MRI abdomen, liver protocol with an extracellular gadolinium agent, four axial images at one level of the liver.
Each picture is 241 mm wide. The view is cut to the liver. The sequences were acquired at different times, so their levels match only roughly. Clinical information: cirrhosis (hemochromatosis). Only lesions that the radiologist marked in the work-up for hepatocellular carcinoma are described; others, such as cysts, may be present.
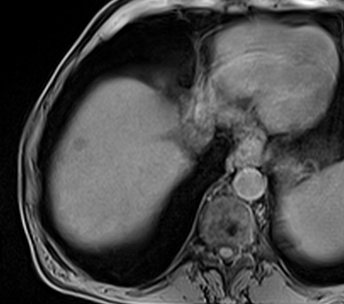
1. Unenhanced T1 fat-sat. An observation of 12 mm in segment 7 is hypointense on pre-contrast T1.
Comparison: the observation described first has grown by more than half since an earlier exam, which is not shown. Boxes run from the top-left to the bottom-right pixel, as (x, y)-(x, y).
Position of the observation: (74, 138)-(86, 151).
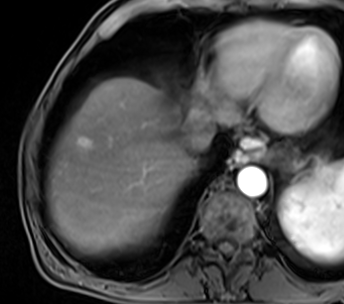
2. Fat-suppressed T1, arterial phase. The observation is hyperenhancing in the arterial phase. The observation lies within (77, 137)-(93, 147).
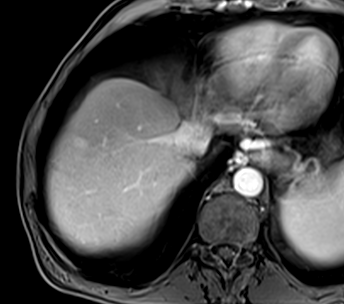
3. T1 fat-sat after contrast, portal venous phase. The observation does not wash out in the portal venous phase and has no enhancing capsule. Bounding box of the observation: (74, 138)-(86, 146).
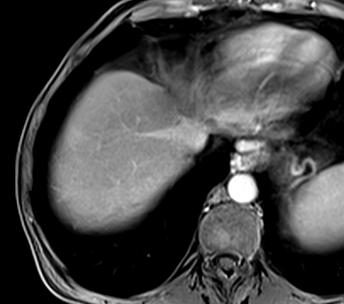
4. Delayed phase T1 with fat suppression. The observation cannot be told from the liver in the delayed phase.
Conclusion: Observation of 12 mm in segment 7. LR-4, probably HCC. The major features alone would give LR-5; the radiologist chose one step lower. The radiologist's working diagnosis was a dysplastic nodule.